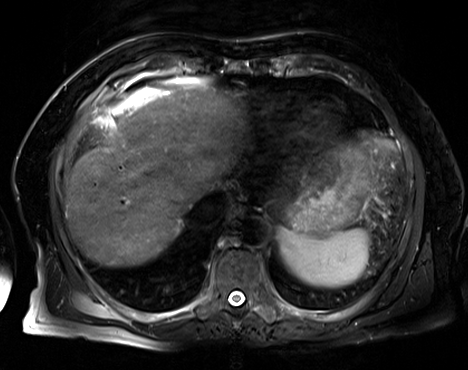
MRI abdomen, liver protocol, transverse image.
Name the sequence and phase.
T2 with fat suppression.
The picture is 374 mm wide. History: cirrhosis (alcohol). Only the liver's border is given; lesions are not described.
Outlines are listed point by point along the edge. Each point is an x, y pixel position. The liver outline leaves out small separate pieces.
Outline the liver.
The outline of the liver runs through (187, 95) (214, 95) (223, 97) (232, 102) (239, 111) (240, 117) (240, 154) (178, 217) (178, 227) (175, 234) (162, 251) (148, 259) (132, 263) (112, 263) (96, 259) (83, 250) (76, 241) (72, 234) (67, 217) (66, 190) (73, 170) (83, 157) (96, 146) (104, 142) (115, 141) (122, 125) (135, 113) (164, 101).